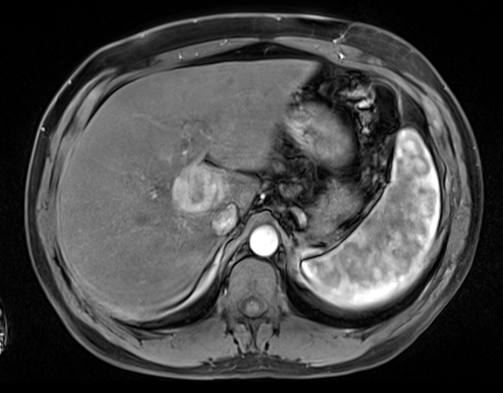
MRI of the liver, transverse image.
T1 fat-sat after contrast, arterial phase.
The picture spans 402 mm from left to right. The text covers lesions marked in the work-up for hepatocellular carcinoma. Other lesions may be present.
Findings: A 7.0 cm segment I lesion is seen. It shows arterial phase hyperenhancement.
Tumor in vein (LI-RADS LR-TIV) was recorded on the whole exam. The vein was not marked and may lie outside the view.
IMPRESSION: Recorded as hepatocellular carcinoma.